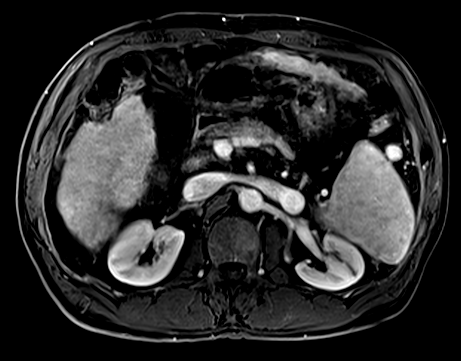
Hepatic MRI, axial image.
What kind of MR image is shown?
Portal venous phase T1 with fat suppression.
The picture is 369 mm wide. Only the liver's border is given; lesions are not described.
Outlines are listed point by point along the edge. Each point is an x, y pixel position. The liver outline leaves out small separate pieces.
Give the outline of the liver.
Liver outline: 132,97 140,99 140,104 146,111 147,123 152,131 154,150 150,166 153,173 146,179 143,191 138,197 126,208 119,209 113,215 111,227 98,246 92,246 67,220 62,209 61,188 67,161 66,154 75,135 83,126 87,123 102,124 110,121 117,108 126,99 128,100. A separate part of the liver in this plane: 268,52 280,54 285,59 287,57 290,59 299,59 311,66 321,65 334,77 352,86 355,93 348,93 339,85 321,77 313,77 304,71 298,71 291,67 273,64 264,58 263,54. A separate part of the liver in this plane: 204,155 208,158 199,166 190,169 183,168 189,161 197,160.